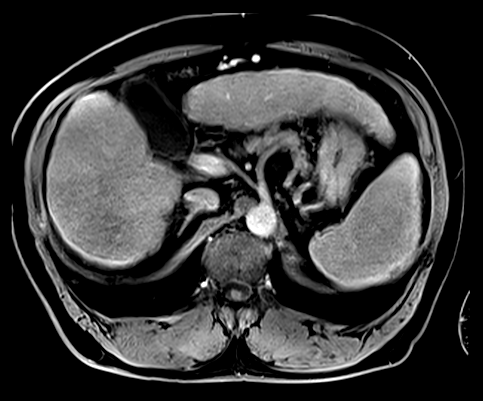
MRI of the liver, transverse image.
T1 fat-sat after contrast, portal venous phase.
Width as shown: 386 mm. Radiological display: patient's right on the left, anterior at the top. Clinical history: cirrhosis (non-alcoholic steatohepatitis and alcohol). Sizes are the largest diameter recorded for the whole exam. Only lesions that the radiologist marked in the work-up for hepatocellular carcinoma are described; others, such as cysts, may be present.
IMPRESSION: This patient had no HCC.